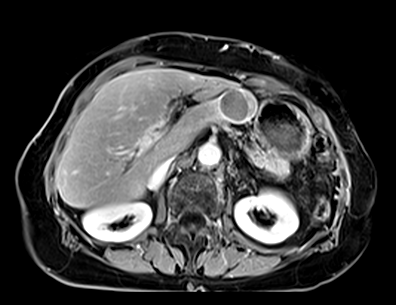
MRI abdomen, liver protocol, transverse image.
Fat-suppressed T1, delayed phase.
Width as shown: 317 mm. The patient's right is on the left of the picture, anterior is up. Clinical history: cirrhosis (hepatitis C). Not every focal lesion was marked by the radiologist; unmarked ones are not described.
Lesion of 32 mm in the liver. It shows washout in the delayed phase and has an enhancing capsule.